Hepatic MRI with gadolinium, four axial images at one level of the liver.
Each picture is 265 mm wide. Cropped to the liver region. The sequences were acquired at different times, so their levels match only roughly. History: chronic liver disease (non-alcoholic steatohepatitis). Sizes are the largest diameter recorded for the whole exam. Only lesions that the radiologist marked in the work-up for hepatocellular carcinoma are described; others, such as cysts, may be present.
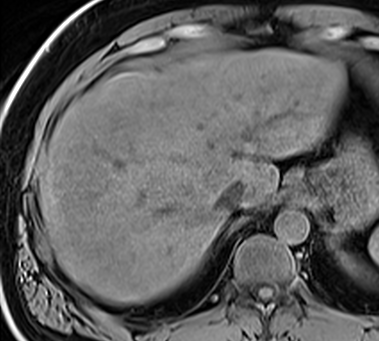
Image 1: Fat-suppressed T1 before contrast.
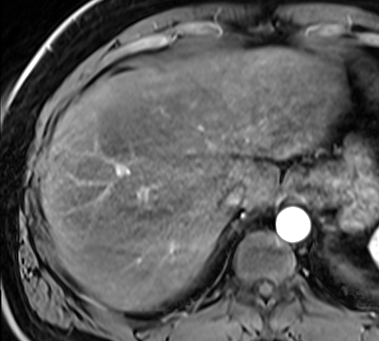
Image 2: Fat-suppressed T1, arterial phase.
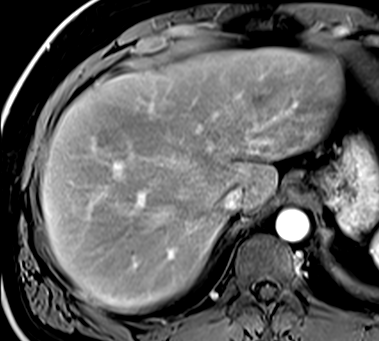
Image 3: Portal venous phase T1 with fat suppression.
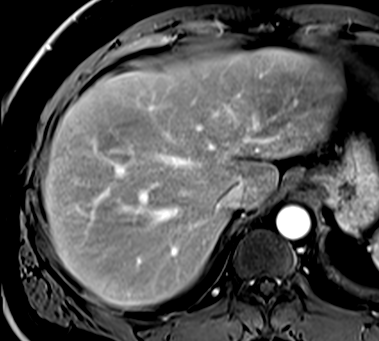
Image 4: Delayed phase T1 with fat suppression.
No HCC was found on this exam.